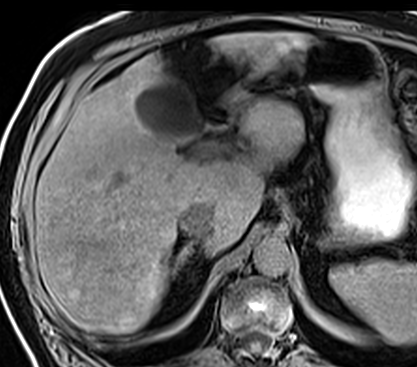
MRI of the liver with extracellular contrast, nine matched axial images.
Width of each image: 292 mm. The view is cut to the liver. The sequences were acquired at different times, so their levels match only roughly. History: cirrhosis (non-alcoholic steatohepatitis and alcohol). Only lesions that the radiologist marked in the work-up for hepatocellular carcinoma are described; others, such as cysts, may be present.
Image 1 of 9: Fat-suppressed T1 before contrast. A 12 mm segment III observation is brighter than the liver on pre-contrast T1.
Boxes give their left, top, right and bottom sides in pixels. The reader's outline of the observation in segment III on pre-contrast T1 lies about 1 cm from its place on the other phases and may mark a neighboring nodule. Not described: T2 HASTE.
The observation in segment III lies within left=277, top=41, right=287, bottom=51.
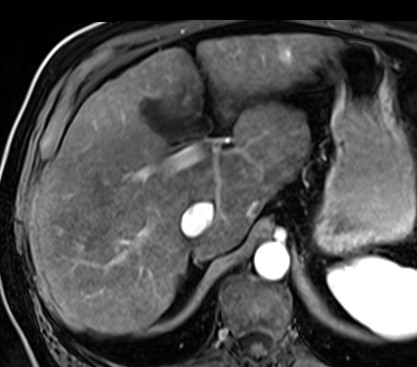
Image 2 of 9: Fat-suppressed T1, arterial phase. The observation in segment III is hyperenhancing in the arterial phase. The observation in segment III lies within left=282, top=51, right=290, bottom=62.
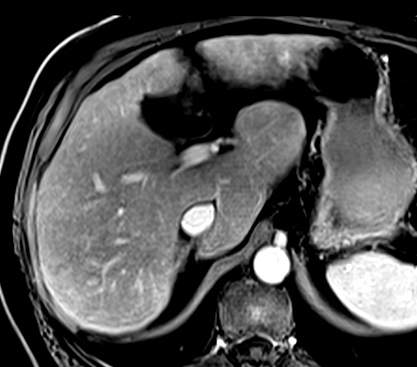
Image 3 of 9: Fat-suppressed T1, portal venous phase. The observation in segment III is brighter than the liver in the portal venous phase and shows no capsule. Bounding box of the observation in segment III: left=281, top=51, right=287, bottom=67.
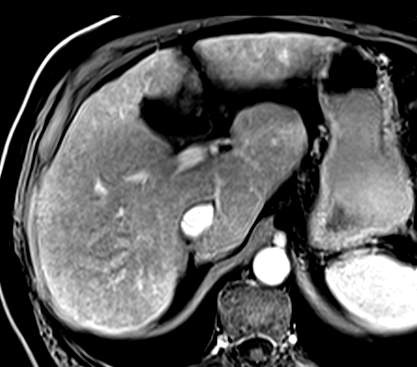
Image 4 of 9: Delayed phase T1 with fat suppression. The observation in segment III is brighter than the liver in the delayed phase. The observation in segment III lies within left=277, top=51, right=287, bottom=63.
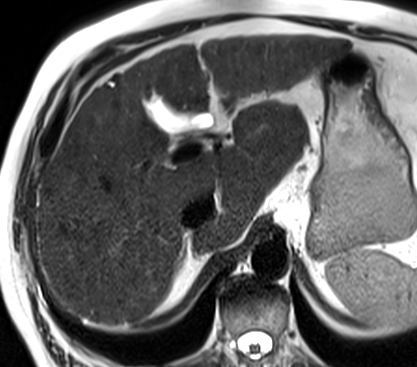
Image 5 of 9: T2 HASTE.
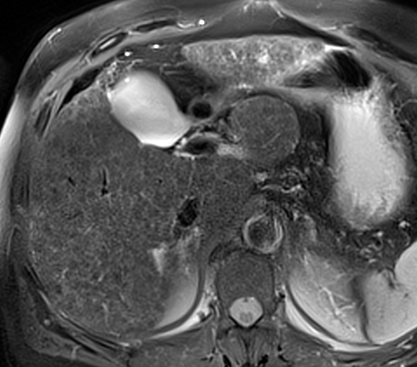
Image 6 of 9: T2 with fat suppression. The observation in segment III is hyperintense on T2. Bounding box of the observation in segment III: left=257, top=54, right=270, bottom=63.
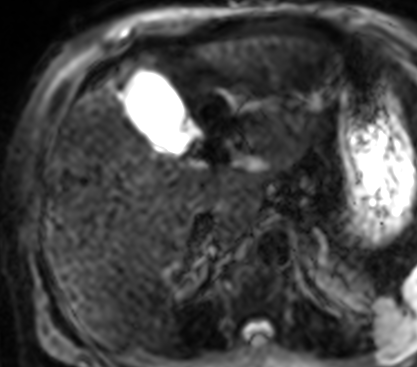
Image 7 of 9: Diffusion-weighted, low b-value, b50.
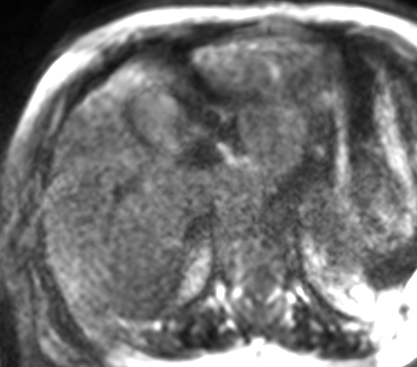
Image 8 of 9: DWI at high b-value (b = 800). The observation in segment III cannot be told from the liver on high b-value diffusion.
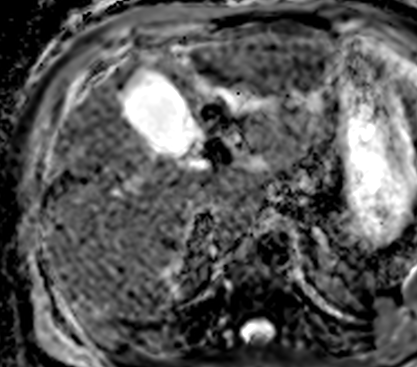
Image 9 of 9: Apparent diffusion coefficient map. The observation in segment III cannot be told from the liver on the ADC map.
The radiologist also recorded washout, which is hard to see on these images. There is no restricted diffusion. Major features: arterial phase hyperenhancement and washout. LI-RADS category LR-5 (definitely HCC). Diagnosed as hepatocellular carcinoma on imaging. Another marked finding is a 12 mm observation in segment VII (LR-3, presumed dysplastic nodule).